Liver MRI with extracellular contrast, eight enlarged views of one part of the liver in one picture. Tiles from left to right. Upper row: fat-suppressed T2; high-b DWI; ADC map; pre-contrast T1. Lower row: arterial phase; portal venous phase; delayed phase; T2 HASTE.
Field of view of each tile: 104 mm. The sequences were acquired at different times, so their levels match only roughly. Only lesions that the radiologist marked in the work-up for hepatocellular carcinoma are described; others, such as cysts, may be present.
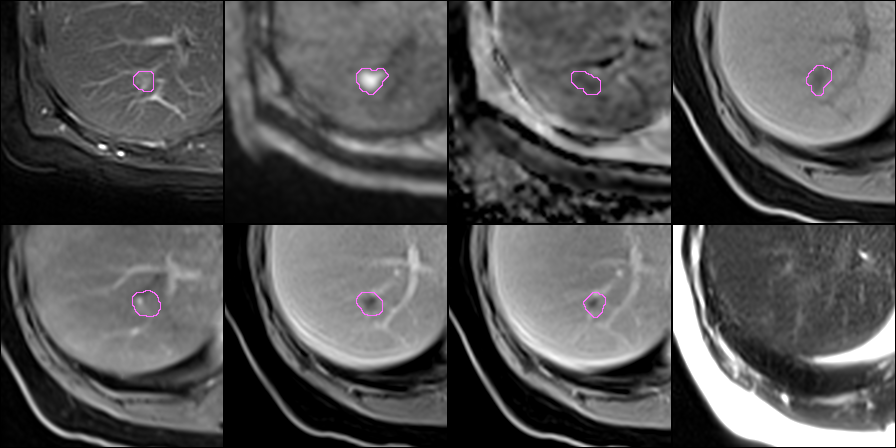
FINDINGS: A lesion of 14 mm in segment 6 is seen. It is hyperintense on T2. It is brighter than the liver on high b-value diffusion. It is visible on the ADC map. It has low signal on pre-contrast T1. It has nearly the same signal as the liver in the arterial phase. It is darker than the liver in the portal venous phase (washout). It is darker than the liver in the delayed phase (washout).
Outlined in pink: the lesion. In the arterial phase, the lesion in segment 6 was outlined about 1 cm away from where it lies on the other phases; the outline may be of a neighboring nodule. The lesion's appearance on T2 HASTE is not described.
Summary: 14 mm lesion in segment 6. LR-M, probably or definitely malignant, not specific for HCC. Biopsy showed moderately differentiated hepatocellular carcinoma.